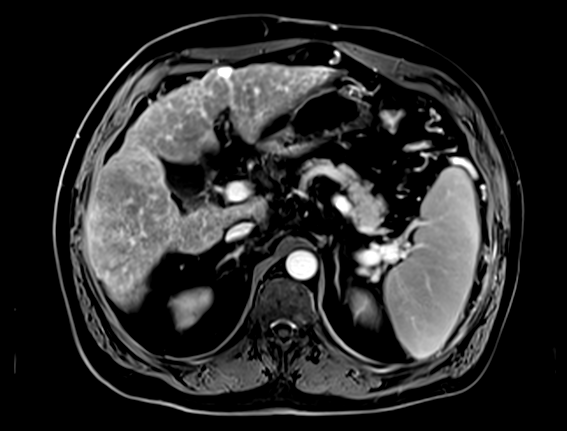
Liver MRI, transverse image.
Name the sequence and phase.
Fat-suppressed T1, delayed phase.
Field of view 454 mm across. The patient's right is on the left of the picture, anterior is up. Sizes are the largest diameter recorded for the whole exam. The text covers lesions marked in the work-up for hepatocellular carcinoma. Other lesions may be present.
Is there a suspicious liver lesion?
There is a 48 mm segment 5 mass. It has nearly the same signal as the liver in the delayed phase and is bordered by an enhancing capsule. This slice passes off its center. The radiologist also recorded washout in the delayed phase, which is at most subtle on this image.
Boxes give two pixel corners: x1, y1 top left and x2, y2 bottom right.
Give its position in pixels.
Position of the mass: x1=128 y1=147 x2=162 y2=185.
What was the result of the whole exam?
Reading of the full exam: LI-RADS LR-5. Biopsy: well differentiated hepatocellular carcinoma.